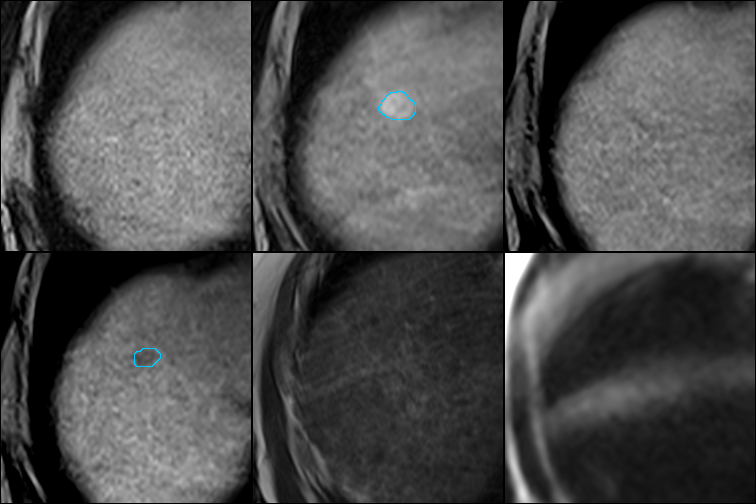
MRI abdomen, liver protocol with gadolinium, a panel of six enlarged axial views of the same region.
Tiles from left to right. Upper row: pre-contrast T1; arterial phase; portal venous phase. Lower row: delayed phase; T2 with incomplete fat suppression; high-b DWI.
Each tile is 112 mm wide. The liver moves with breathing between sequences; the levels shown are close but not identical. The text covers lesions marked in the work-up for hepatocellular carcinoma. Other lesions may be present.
Reading: There is a 1.4 cm segment 8 nodule. It shows arterial phase hyperenhancement. It washes out in the delayed phase. It cannot be told from the liver on pre-contrast T1, in the portal venous phase or on high b-value diffusion.
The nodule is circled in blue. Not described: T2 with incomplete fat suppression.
Summary: 1.4 cm segment 8 nodule. LI-RADS LR-4. The major features alone would give LR-5; the radiologist chose one step lower. The radiologist's working diagnosis was a dysplastic nodule.